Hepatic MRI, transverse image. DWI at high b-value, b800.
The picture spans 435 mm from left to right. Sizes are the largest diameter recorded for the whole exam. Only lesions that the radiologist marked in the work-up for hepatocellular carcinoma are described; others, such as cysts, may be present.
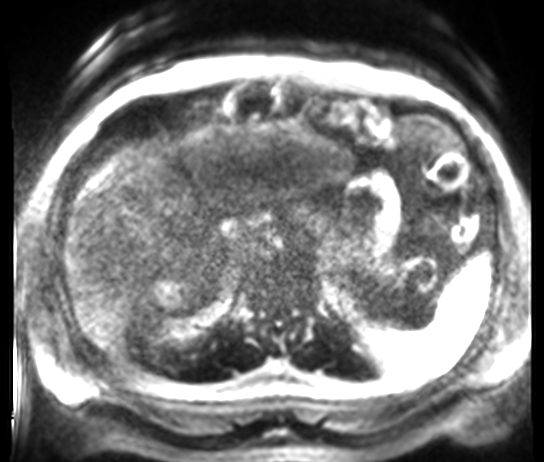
Reading: There is a lesion of 32 mm in segment 6. It is hyperintense on high b-value diffusion.
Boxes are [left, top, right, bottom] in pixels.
Bounding box of the lesion: [156, 281, 181, 308].
Conclusion: On the whole exam it was read as LR-5 (definitely HCC). HCC by imaging criteria.